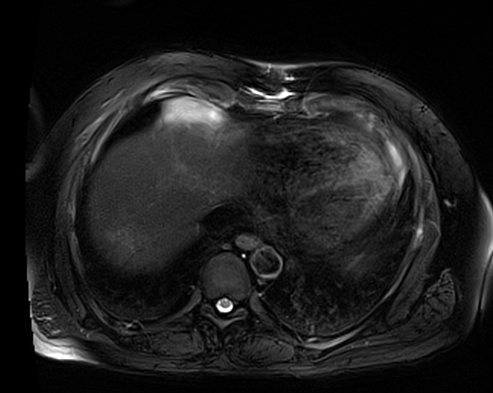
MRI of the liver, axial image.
T2 fat-sat.
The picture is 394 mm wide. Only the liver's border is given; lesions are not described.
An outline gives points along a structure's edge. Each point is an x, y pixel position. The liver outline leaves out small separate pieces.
The outline of the liver runs through (160, 126) (172, 127) (174, 129) (215, 129) (227, 132) (230, 138) (238, 146) (244, 158) (244, 179) (241, 187) (236, 192) (230, 193) (224, 198) (211, 201) (203, 206) (195, 221) (192, 236) (183, 248) (146, 265) (137, 265) (135, 263) (125, 262) (115, 257) (102, 241) (97, 231) (94, 219) (94, 190) (99, 174) (109, 158) (135, 138).